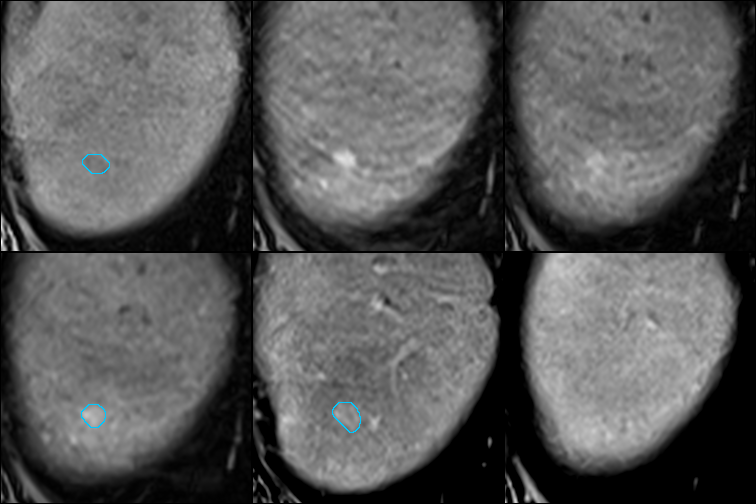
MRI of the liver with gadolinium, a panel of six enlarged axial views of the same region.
Tiles from left to right. Upper row: pre-contrast T1; first of three arterial acquisitions; arterial phase, second of three in one breath-hold. Lower row: arterial phase, third of three in one breath-hold; portal venous phase; delayed phase.
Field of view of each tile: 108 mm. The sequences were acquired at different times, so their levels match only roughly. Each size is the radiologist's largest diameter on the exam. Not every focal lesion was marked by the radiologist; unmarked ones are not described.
A nodule of 13 mm in segment VII is seen. It is hypointense on pre-contrast T1. It is hyperenhancing in the arterial phase. It does not wash out in the portal venous phase and has no enhancing capsule. It cannot be told from the liver in the delayed phase.
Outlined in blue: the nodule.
LR-2 (probably benign). Recorded as a hemangioma.